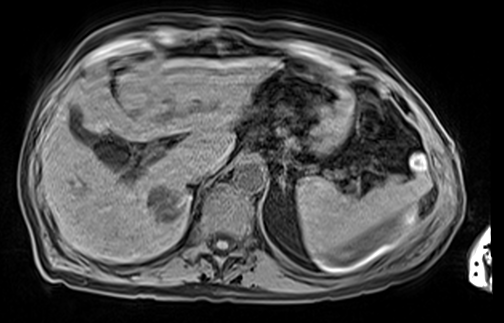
MRI abdomen, liver protocol, axial slice.
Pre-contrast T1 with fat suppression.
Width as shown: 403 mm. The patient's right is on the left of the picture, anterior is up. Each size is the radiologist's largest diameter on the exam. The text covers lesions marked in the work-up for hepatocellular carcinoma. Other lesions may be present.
There is an observation of 35 mm in segment VII. It has low signal on pre-contrast T1.
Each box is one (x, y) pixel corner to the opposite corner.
The observation lies within (143, 188) to (184, 225).